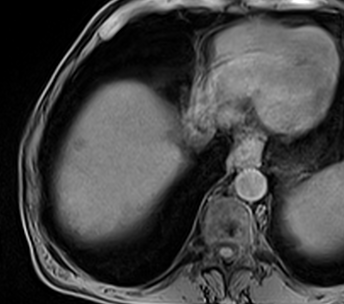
MRI abdomen, liver protocol with an extracellular gadolinium agent, eight matched axial images.
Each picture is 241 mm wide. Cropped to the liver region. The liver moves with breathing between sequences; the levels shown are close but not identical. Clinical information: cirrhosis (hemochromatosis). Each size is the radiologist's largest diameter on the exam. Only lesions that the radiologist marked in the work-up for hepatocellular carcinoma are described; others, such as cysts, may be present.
Image 1: Unenhanced T1 fat-sat. A 12 mm lesion in segment 7 has low signal on pre-contrast T1.
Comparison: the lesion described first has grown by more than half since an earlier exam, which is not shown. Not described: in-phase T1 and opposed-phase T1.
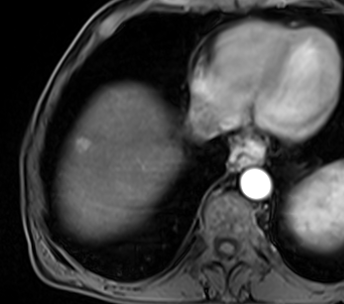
Image 2: T1 fat-sat after contrast, arterial phase. The lesion shows arterial phase hyperenhancement.
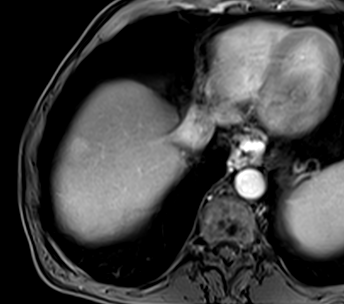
Image 3: Portal venous phase T1 with fat suppression. The lesion shows no washout in the portal venous phase and shows no capsule.
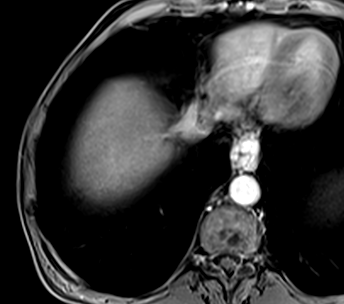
Image 4: Fat-suppressed T1, delayed phase. The lesion cannot be told from the liver in the delayed phase.
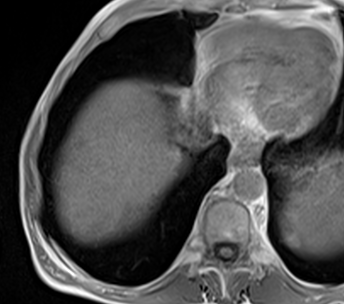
Image 5: In-phase T1.
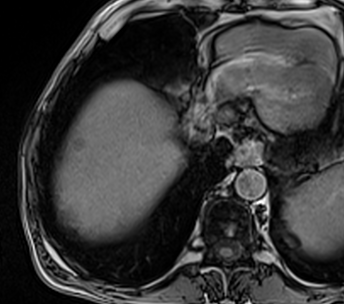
Image 6: Opposed-phase T1.
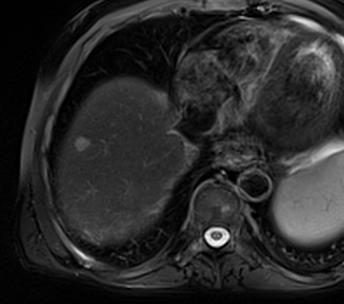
Image 7: Fat-suppressed T2. The lesion is brighter than the liver on T2.
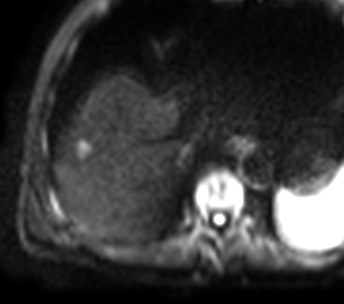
Image 8: DWI at high b-value (b = 800). The lesion is brighter than the liver on high b-value diffusion.
Summary: 12 mm lesion in segment 7. Major LI-RADS features recorded: arterial phase hyperenhancement and threshold growth. LI-RADS category LR-4 (probably HCC). The major features alone would give LR-5; the radiologist chose one step lower. The radiologist's working diagnosis was a dysplastic nodule.